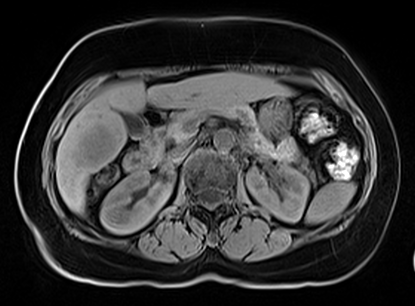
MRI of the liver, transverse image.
Unenhanced T1 fat-sat.
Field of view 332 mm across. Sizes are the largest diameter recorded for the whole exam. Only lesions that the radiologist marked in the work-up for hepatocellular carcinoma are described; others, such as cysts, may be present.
This image shows a lesion of 47 mm in segment 5. It is hypointense on pre-contrast T1. This slice passes off its center. On the whole exam it was read as LI-RADS category LR-5 (definitely HCC). Biopsy: well differentiated hepatocellular carcinoma.